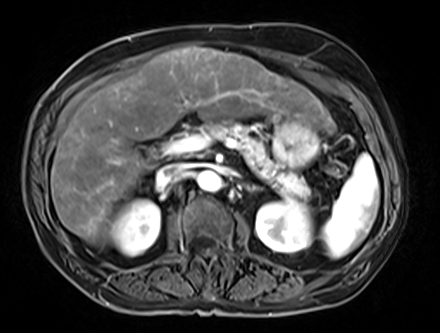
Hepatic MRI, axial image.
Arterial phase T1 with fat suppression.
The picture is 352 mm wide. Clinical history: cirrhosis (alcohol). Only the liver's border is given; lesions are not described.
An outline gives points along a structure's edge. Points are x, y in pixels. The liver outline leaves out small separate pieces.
The liver's border passes through (188, 48) (199, 48) (217, 54) (238, 56) (248, 59) (277, 78) (303, 86) (327, 115) (334, 131) (311, 117) (297, 112) (267, 111) (248, 112) (239, 115) (213, 115) (208, 113) (199, 105) (187, 106) (168, 127) (155, 135) (140, 139) (140, 172) (115, 198) (103, 229) (98, 234) (89, 238) (81, 232) (69, 227) (62, 221) (56, 207) (52, 169) (62, 140) (78, 112) (91, 98) (113, 89) (130, 79) (162, 53) (176, 49).